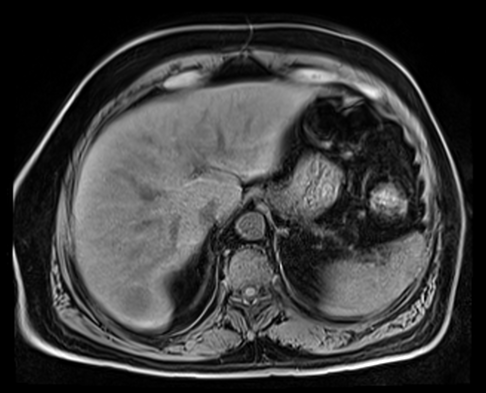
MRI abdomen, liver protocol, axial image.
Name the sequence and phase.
Unenhanced T1 fat-sat.
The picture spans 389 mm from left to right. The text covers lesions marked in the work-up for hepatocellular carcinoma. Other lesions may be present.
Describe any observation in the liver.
Observation of 50 mm in segments VI and VII. It is darker than the liver on pre-contrast T1. It is cut away from its widest part here.
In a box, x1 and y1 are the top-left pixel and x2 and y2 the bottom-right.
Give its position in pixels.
Position of the observation: x1=124 y1=288 x2=160 y2=322.
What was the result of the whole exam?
On the whole exam it was read as LI-RADS LR-5. Diagnosed as hepatocellular carcinoma on imaging.